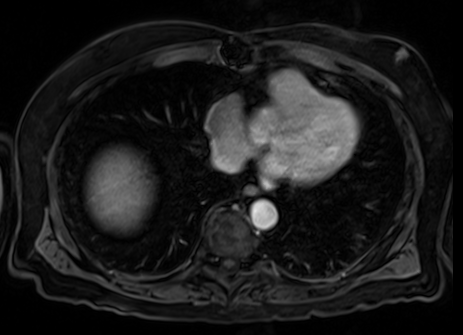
Hepatic MRI, transverse image.
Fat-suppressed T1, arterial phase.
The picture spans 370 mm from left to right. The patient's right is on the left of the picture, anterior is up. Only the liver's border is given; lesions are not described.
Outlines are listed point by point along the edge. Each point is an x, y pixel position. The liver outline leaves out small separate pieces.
The outline of the liver runs through (117, 151) (125, 151) (140, 158) (149, 168) (151, 180) (150, 200) (146, 212) (136, 222) (123, 226) (111, 226) (106, 224) (97, 217) (90, 203) (90, 176) (92, 171) (109, 155).